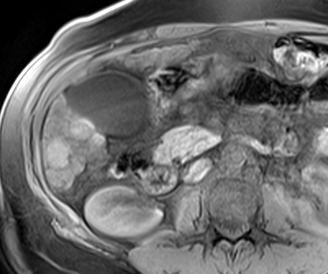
MRI abdomen, liver protocol with extracellular contrast, one level of the liver on four sequences.
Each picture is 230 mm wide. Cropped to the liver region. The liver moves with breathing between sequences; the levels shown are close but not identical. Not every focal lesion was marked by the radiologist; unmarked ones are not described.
(1/4) Fat-suppressed T1 before contrast. A nodule of 18 mm in segment VI has high signal on pre-contrast T1.
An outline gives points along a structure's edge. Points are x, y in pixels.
Outline of the 18 mm nodule in segment VI: 77,120 86,120 91,123 94,128 91,137 79,138 74,135 72,124.
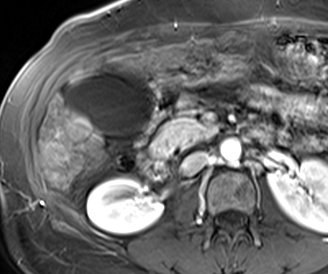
(2/4) T1 fat-sat after contrast, arterial phase. The 18 mm nodule in segment VI is hyperintense in the arterial phase. Outline of the 18 mm nodule in segment VI: 79,118 84,119 91,126 91,131 84,140 76,140 69,133 69,126 73,121.
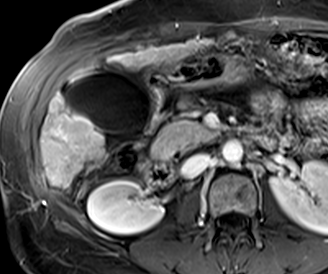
(3/4) Fat-suppressed T1, portal venous phase. The 18 mm nodule in segment VI cannot be told from the liver in the portal venous phase.
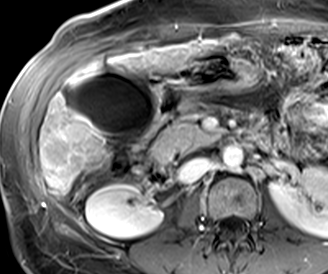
(4/4) T1 fat-sat after contrast, delayed phase. The 18 mm nodule in segment VI is about isointense to the liver in the delayed phase and has no enhancing capsule. The outline of the 18 mm nodule in segment VI runs through 79,117 82,117 91,127 89,134 84,139 76,139 69,132 69,126.
The radiologist also recorded washout in the delayed phase, which is at most subtle on these images. Major features: arterial phase hyperenhancement and washout. LI-RADS category LR-5 (definitely HCC). HCC by imaging criteria. A further 21 mm segment VI nodule is also in view (LR-5, HCC by imaging).